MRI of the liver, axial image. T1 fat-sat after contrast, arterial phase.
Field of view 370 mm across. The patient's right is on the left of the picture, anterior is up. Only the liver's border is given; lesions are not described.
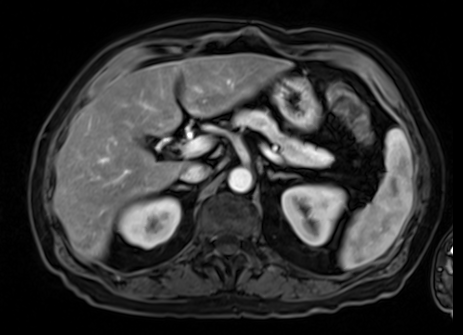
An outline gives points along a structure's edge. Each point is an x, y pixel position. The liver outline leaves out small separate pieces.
The outline of the liver runs through 215,55 270,56 279,59 282,62 285,71 268,79 248,96 228,107 223,112 196,106 187,99 180,102 173,109 165,130 157,135 146,138 145,141 149,155 154,160 183,162 190,172 188,178 179,186 169,190 140,194 125,200 121,204 114,220 109,251 95,257 85,256 78,253 71,245 56,215 58,155 66,127 77,114 103,90 128,72 141,67.